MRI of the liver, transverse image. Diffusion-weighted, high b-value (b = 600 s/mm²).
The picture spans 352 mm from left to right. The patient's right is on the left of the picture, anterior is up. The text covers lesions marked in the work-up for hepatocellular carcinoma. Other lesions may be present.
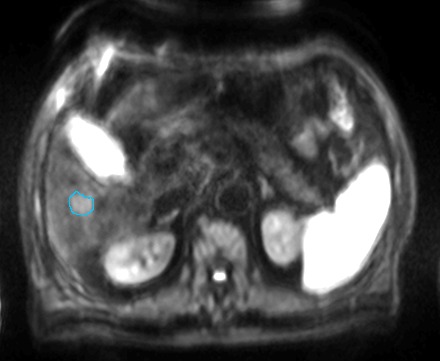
This image shows a 3.0 cm segment V lesion. It has high signal on high b-value diffusion. It is cut away from its widest part here.
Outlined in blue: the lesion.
With all sequences, the radiologist's category is LI-RADS LR-5. HCC by imaging criteria.